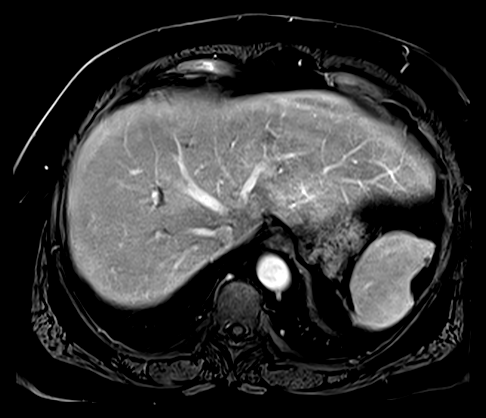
Liver MRI, transverse image.
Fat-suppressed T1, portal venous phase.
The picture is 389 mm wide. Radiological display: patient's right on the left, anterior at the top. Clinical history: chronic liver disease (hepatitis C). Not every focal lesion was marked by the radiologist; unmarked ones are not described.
- Impression: No HCC was found on this exam.
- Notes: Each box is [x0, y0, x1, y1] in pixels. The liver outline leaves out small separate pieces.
The liver lies within [69, 93, 432, 304].